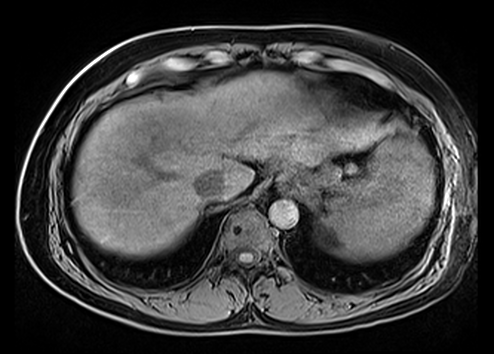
MRI of the liver, transverse image.
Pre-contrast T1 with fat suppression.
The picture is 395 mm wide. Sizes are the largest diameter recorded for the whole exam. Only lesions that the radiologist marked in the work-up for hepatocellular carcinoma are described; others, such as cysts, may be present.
Lesion of 3.7 cm in segment II. It has nearly the same signal as the liver on pre-contrast T1. On the whole exam it was read as LR-5, definitely HCC. HCC by imaging criteria.